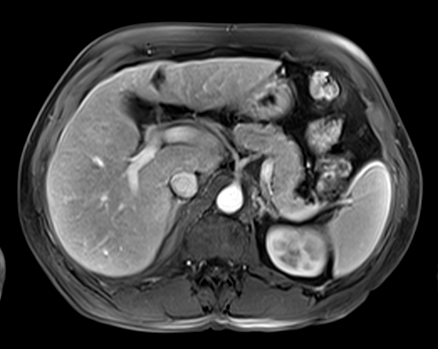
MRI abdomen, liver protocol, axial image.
Fat-suppressed T1, portal venous phase.
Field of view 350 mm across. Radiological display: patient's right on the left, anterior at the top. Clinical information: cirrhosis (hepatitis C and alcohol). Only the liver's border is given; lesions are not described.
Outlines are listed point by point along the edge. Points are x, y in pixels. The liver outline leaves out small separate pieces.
The outline of the liver runs through (217, 60) (250, 60) (252, 62) (272, 62) (276, 64) (266, 76) (223, 105) (200, 108) (185, 101) (150, 98) (141, 91) (131, 91) (127, 95) (126, 113) (137, 134) (131, 150) (123, 158) (123, 187) (128, 195) (137, 196) (141, 192) (141, 173) (163, 151) (168, 148) (196, 148) (200, 144) (200, 136) (207, 138) (217, 149) (217, 162) (207, 178) (205, 178) (202, 167) (188, 167) (178, 170) (167, 178) (167, 187) (170, 190) (167, 217) (163, 223) (162, 237) (150, 262) (140, 269) (121, 274) (105, 273) (89, 266) (77, 257) (65, 243) (49, 202) (50, 168) (60, 142) (72, 125) (74, 117) (96, 89) (123, 72) (137, 70) (149, 64) (184, 65) (215, 62).